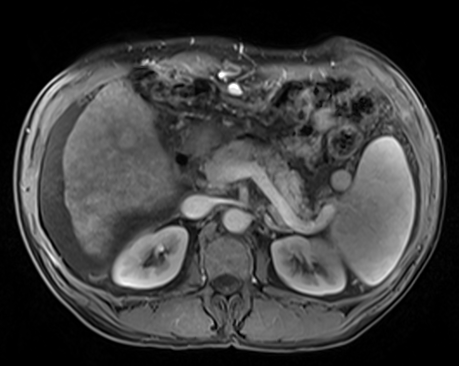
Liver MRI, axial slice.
T1 fat-sat after contrast, arterial phase.
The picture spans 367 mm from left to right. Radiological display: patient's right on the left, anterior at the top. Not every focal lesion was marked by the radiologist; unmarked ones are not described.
There is an 18 mm nodule in segment 5. It is hyperintense in the arterial phase.
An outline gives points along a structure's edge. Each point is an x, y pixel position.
The outline of the nodule runs through 128,131 133,132 134,142 131,146 122,147 119,142. Reading of the full exam: LR-5 (definitely HCC). HCC by imaging criteria.